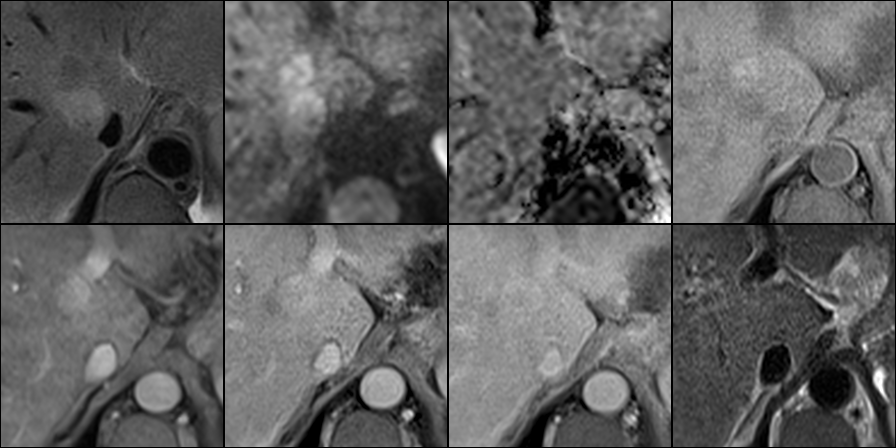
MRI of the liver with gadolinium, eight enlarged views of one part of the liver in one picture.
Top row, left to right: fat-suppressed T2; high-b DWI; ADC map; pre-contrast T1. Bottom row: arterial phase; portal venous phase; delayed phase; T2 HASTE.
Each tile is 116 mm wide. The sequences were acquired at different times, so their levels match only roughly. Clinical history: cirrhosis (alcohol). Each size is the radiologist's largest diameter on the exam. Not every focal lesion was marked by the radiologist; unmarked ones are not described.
- Findings: A 24 mm segment 8 observation is seen. It has low signal on T2. It is hyperintense on high b-value diffusion. It has high signal on pre-contrast T1. It is hyperintense in the arterial phase. It has nearly the same signal as the liver in the portal venous phase. It has nearly the same signal as the liver in the delayed phase and has an enhancing capsule. It cannot be told from the liver on the ADC map. The radiologist also recorded washout, which is at most subtle on these views.
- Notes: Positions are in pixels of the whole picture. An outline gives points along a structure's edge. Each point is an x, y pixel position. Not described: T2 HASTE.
- Position: Outline of the 24 mm observation in segment 8 on the portal venous phase tile: 297,278 307,281 314,291 314,306 311,311 304,314 290,314 280,301 281,287 287,281. Outline of the 24 mm observation in segment 8 on the arterial phase tile: 72,281 84,282 87,286 87,298 73,310 65,311 60,306 61,288.
- Impression: Observation of 24 mm in segment 8. Major features: arterial phase hyperenhancement, washout and an enhancing capsule. LI-RADS LR-5. Biopsy showed hepatocellular carcinoma. Another marked finding is a 28 mm segment 8 observation (LR-5, biopsy-proven HCC).